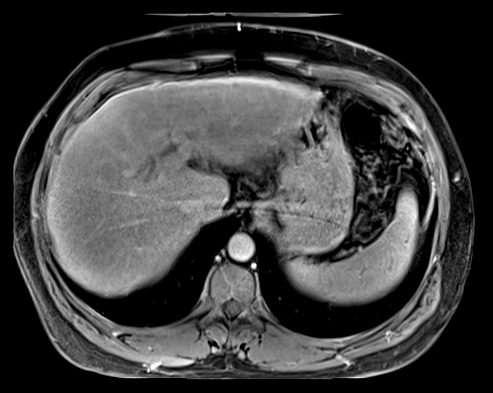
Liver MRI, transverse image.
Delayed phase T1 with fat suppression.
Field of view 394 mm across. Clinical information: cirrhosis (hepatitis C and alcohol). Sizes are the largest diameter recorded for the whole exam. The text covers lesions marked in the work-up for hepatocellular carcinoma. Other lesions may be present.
Findings: There is a segment 8 lesion. It is partly darker than the liver in the delayed phase (subtle washout). It is cut away from its widest part here. The radiologist also recorded an enhancing capsule in the delayed phase.